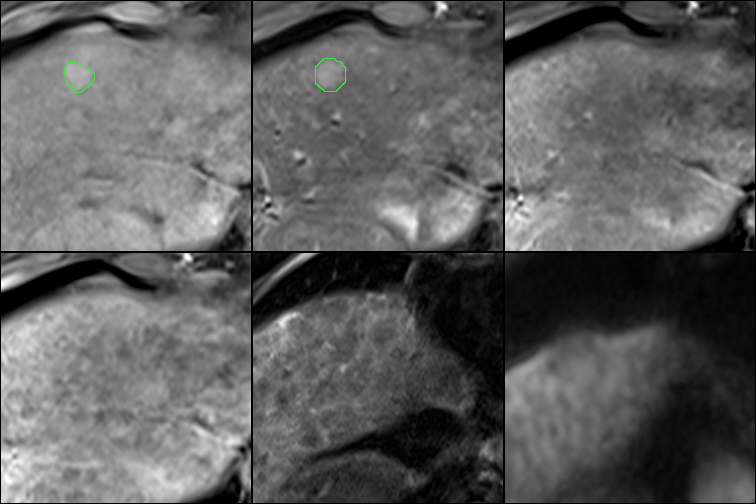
Hepatic MRI with an extracellular gadolinium agent, six enlarged views of one part of the liver in one picture.
Top row, left to right: pre-contrast T1; arterial phase; portal venous phase. Bottom row: delayed phase; fat-suppressed T2; high-b DWI.
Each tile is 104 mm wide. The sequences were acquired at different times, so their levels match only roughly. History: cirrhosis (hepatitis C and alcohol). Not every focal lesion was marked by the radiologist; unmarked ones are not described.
Reading: There is an observation of 12 mm in segment 4. It is hyperintense on pre-contrast T1. It is hyperenhancing in the arterial phase. It is not visible in the portal venous phase, in the delayed phase or on T2.
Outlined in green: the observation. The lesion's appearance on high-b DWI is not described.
Impression: 12 mm observation in segment 4. Major LI-RADS features recorded: arterial phase hyperenhancement. LR-3 (intermediate probability of malignancy). The radiologist's working diagnosis was a dysplastic nodule.